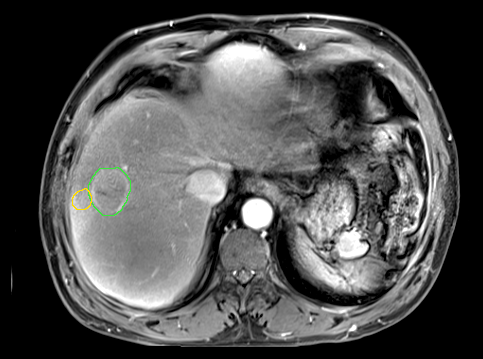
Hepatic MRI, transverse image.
Fat-suppressed T1, portal venous phase.
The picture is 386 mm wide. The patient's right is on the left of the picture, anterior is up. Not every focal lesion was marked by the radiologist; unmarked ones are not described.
21 mm lesion in segment 8. It is about isointense to the liver in the portal venous phase. It is cut away from its widest part here. The radiologist also recorded an enhancing capsule in the portal venous phase. Washout in the portal venous phase was recorded for this lesion and is subtle at most on this image. 37 mm lesion in segment 8. It is about isointense to the liver in the portal venous phase and has an enhancing capsule. Washout in the portal venous phase was recorded for this lesion and is subtle at most on this image.
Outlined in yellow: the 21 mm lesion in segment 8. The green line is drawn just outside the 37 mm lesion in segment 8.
Whole exam. The 21 mm lesion in segment 8: LR-5, HCC by imaging. The 37 mm lesion in segment 8: LR-5, biopsy-proven HCC.